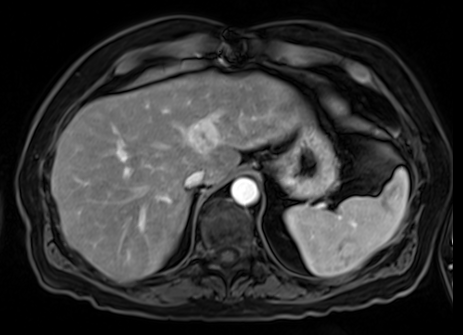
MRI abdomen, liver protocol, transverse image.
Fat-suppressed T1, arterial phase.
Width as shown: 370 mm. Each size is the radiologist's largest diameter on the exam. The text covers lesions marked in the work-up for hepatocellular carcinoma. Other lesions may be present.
This image shows a lesion in segments 2 and 4. It is hyperenhancing in the arterial phase.
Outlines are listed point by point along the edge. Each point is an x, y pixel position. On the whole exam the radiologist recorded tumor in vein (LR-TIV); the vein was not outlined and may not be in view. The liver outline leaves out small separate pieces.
Biopsy showed well differentiated hepatocellular carcinoma.
The outline of the liver runs through 221,72 250,72 268,77 281,84 291,94 295,108 295,122 292,132 285,139 273,145 252,147 242,150 239,153 239,159 231,172 199,191 193,198 185,215 176,241 167,255 163,269 154,279 145,282 127,283 102,274 77,252 55,219 53,213 51,201 52,156 64,127 73,116 100,97 157,84 174,83 203,74 218,74.